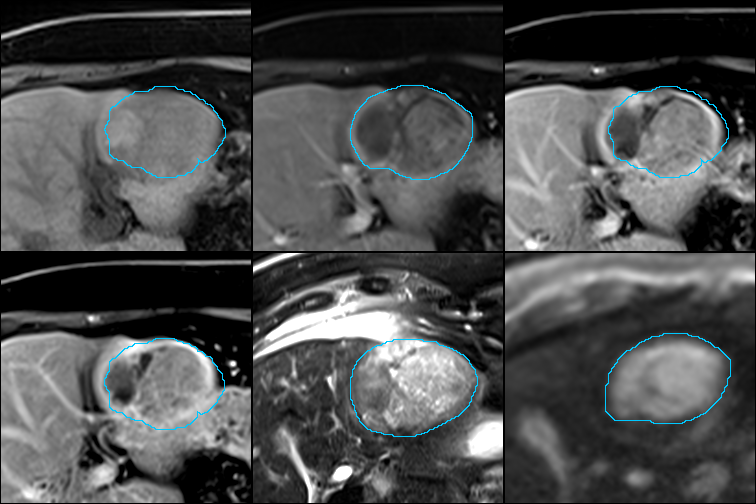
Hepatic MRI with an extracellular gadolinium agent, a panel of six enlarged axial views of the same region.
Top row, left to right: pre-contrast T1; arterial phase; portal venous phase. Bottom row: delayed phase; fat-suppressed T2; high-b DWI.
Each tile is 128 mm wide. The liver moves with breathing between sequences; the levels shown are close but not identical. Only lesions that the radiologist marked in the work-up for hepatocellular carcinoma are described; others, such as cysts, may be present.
Description: A 62 mm lesion in segments 2 and 3 is seen. It has nearly the same signal as the liver on pre-contrast T1. It is darker than the liver in the arterial phase. It is darker than the liver in the portal venous phase (washout). It shows subtle washout in the delayed phase and has an enhancing capsule. It is hyperintense on T2. It is much brighter than the liver on high b-value diffusion. The radiologist also recorded arterial phase hyperenhancement, which is hard to see on these views.
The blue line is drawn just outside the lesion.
IMPRESSION: Lesion of 62 mm in segments 2 and 3. Also recorded: mosaic architecture and necrosis. LR-5 (definitely HCC). Diagnosed as hepatocellular carcinoma on imaging.